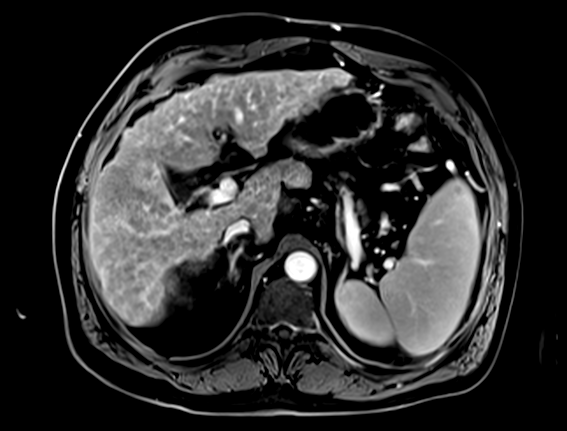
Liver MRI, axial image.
T1 fat-sat after contrast, delayed phase.
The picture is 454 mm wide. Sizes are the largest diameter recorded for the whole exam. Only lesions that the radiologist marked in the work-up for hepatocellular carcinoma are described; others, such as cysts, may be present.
There is a 48 mm segment V mass. It is about isointense to the liver in the delayed phase. It is cut away from its widest part here. The radiologist also recorded an enhancing capsule in the delayed phase. Washout in the delayed phase was recorded for this lesion and is subtle at most on this image. With all sequences, the radiologist's category is LR-5, definitely HCC. Biopsy: well differentiated hepatocellular carcinoma.